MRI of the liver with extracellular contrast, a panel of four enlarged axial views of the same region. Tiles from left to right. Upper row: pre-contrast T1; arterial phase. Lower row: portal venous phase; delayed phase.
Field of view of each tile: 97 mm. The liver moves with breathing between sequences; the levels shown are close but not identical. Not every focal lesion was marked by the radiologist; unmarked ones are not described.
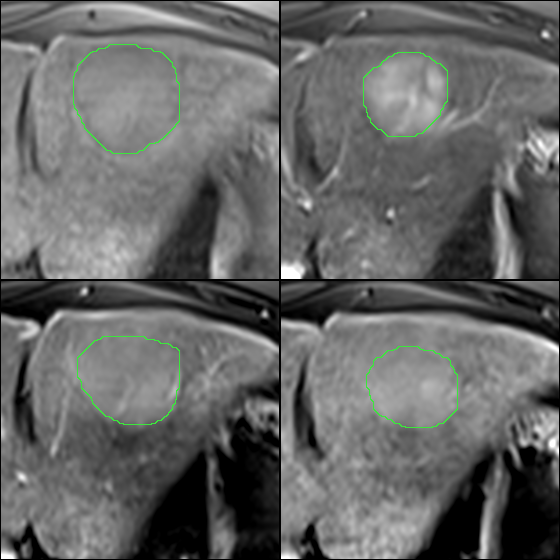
- Findings: There is a lesion of 42 mm in segment 3. It is about isointense to the liver on pre-contrast T1. It is hyperenhancing in the arterial phase. It is brighter than the liver in the portal venous phase. It has nearly the same signal as the liver in the delayed phase. The radiologist also recorded an enhancing capsule. Washout was recorded for this lesion and is subtle at most on these views.
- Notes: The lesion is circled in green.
- Impression: Lesion of 42 mm in segment 3. Major features: arterial phase hyperenhancement, washout and an enhancing capsule. LR-5, definitely HCC. Diagnosed as hepatocellular carcinoma on imaging.